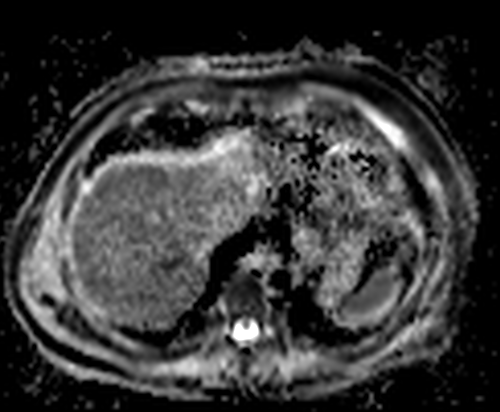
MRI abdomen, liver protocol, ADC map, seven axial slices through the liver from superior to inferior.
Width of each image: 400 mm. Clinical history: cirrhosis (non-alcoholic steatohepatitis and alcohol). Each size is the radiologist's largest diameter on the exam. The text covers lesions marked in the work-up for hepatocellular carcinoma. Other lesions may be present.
Image 1
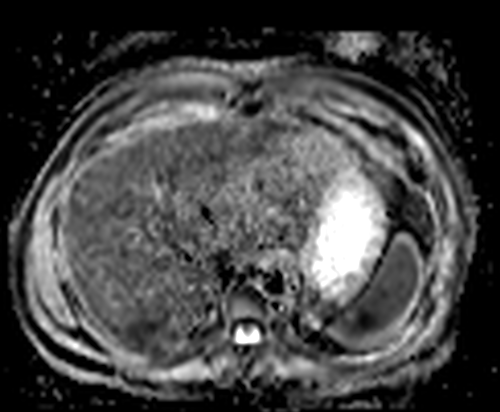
Image 2
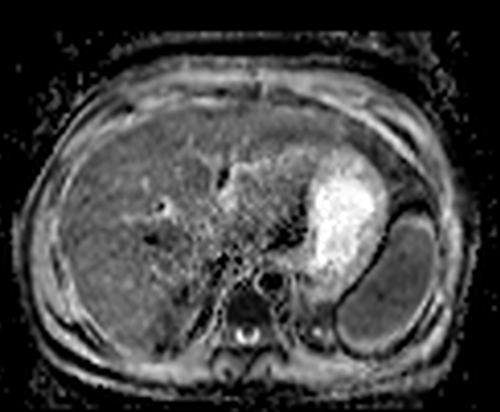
Image 3
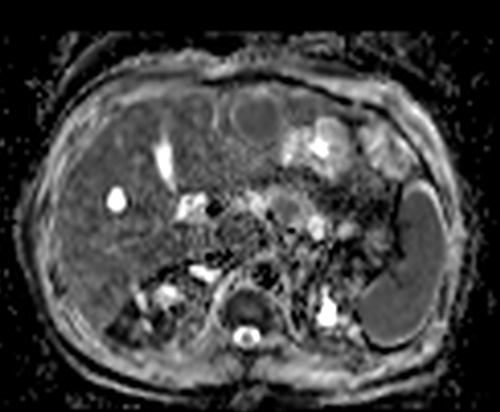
Image 4: An observation of 42 mm in segment 3 has a lower ADC than the liver.
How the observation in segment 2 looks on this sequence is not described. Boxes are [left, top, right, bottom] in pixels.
Position of the observation in segment 3: [234, 97, 278, 137].
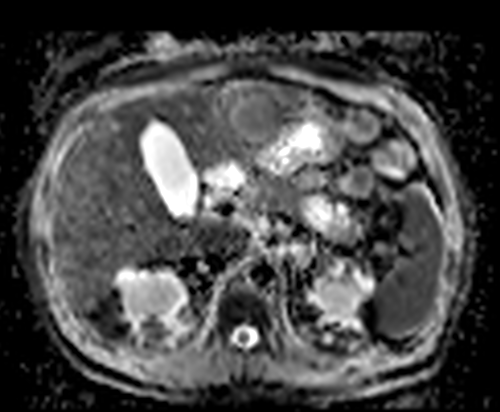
Image 5: The observation in segment 3 is seen again. The observation in segment 3 lies within [234, 97, 274, 133].
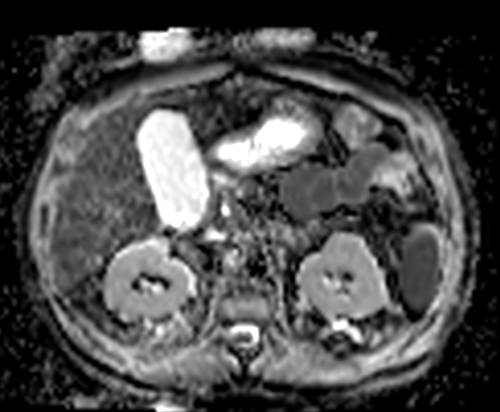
Image 6
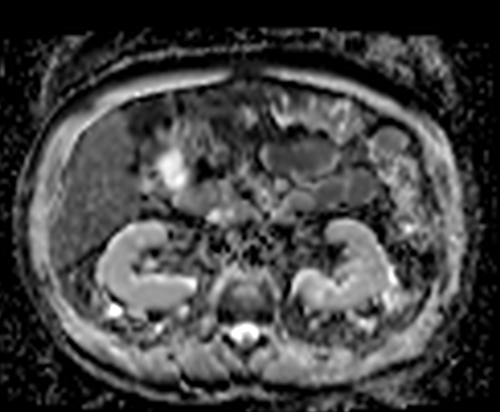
Image 7
Reading: The 17 mm segment 8 observation is not visible on the ADC map.
Impression: Three lesions marked on this exam: 17 mm observation in segment 8, LR-3, presumed dysplastic nodule; observation of 42 mm in segment 3, LR-5, HCC by imaging; observation of 28 mm in segment 2, LR-5, HCC by imaging. Recorded pattern: multiple tumors; Barcelona criteria: beyond early stage. The radiologist recorded mild cirrhotic distortion.